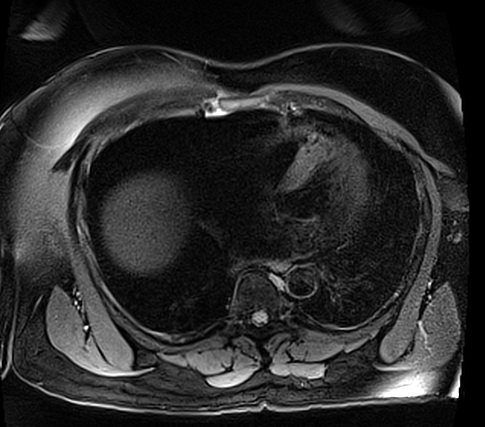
Liver MRI, T2 fat-sat, series of seven axial images through the liver, cranial to caudal.
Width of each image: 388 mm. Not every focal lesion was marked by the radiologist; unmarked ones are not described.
(1/7)
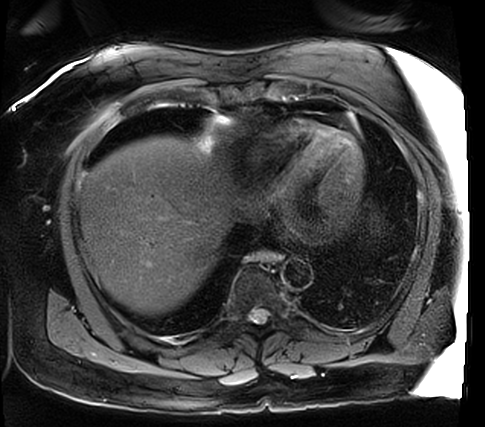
(2/7)
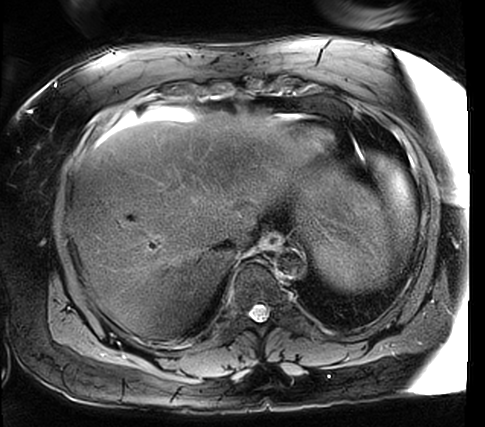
(3/7)
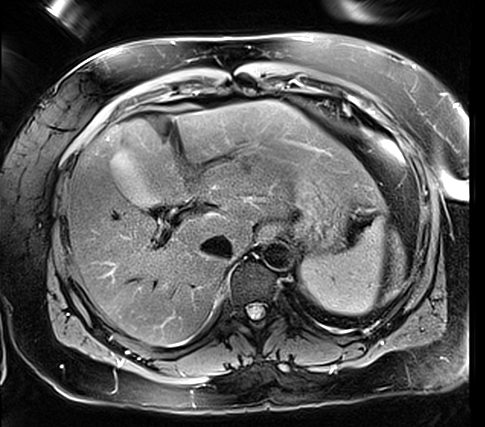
(4/7)
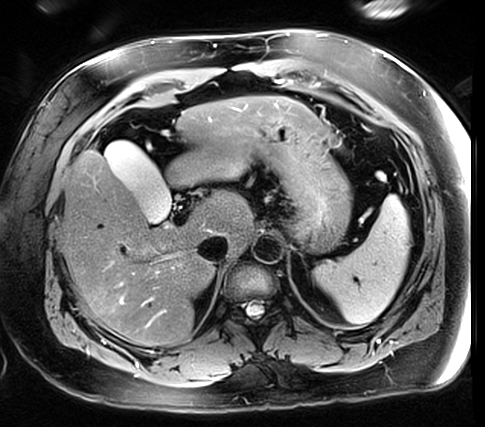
(5/7)
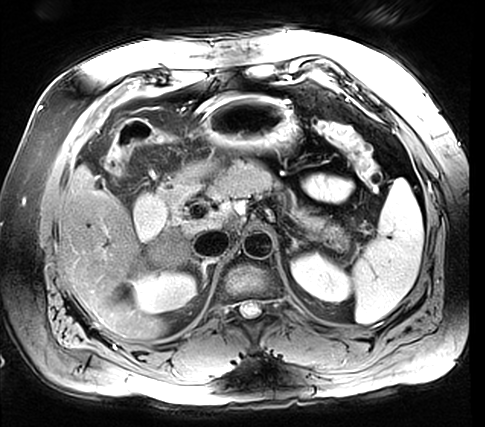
(6/7)
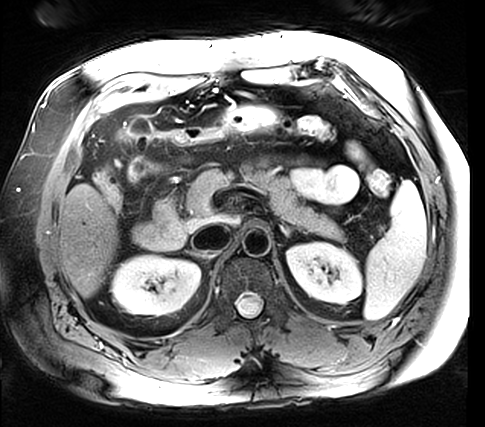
(7/7)
Conclusion: This patient had no HCC. Known cirrhosis.